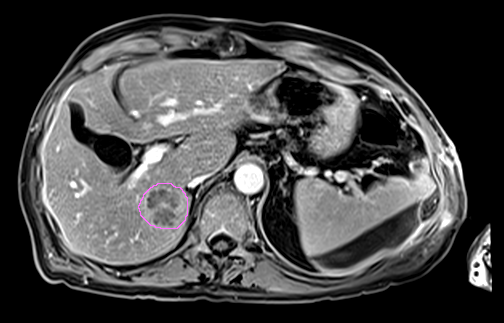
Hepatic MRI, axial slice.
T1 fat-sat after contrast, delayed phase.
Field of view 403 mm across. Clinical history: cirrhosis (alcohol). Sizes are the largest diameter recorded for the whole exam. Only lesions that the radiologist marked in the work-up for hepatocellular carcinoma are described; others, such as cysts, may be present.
A 35 mm segment VII lesion is seen. It is darker than the liver in the delayed phase (washout) and is bordered by an enhancing capsule.
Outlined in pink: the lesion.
With all sequences, the radiologist's category is LI-RADS category LR-5 (definitely HCC). Biopsy: well differentiated hepatocellular carcinoma.